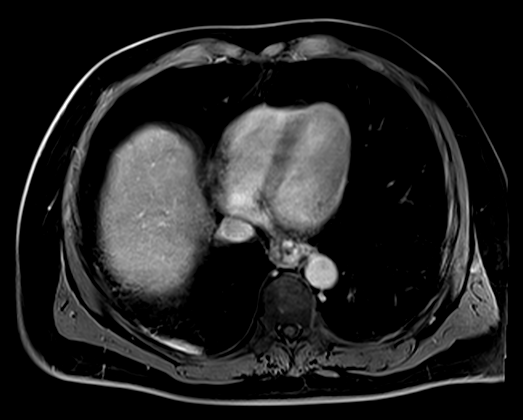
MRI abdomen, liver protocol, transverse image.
Portal venous phase T1 with fat suppression.
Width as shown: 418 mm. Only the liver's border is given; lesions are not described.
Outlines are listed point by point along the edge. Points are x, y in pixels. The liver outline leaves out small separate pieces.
The outline of the liver runs through 147,128 161,130 164,133 173,136 187,151 190,159 192,179 195,183 196,201 203,212 203,225 201,227 200,237 192,252 187,268 180,278 169,289 163,292 147,291 138,284 130,281 117,269 106,249 106,242 103,236 103,225 101,223 103,202 108,191 109,182 113,174 117,156 139,133.